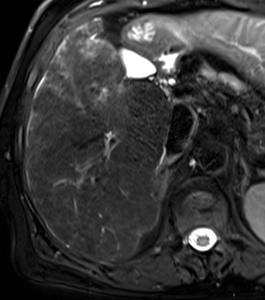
Hepatic MRI with an extracellular gadolinium agent, six matched axial images.
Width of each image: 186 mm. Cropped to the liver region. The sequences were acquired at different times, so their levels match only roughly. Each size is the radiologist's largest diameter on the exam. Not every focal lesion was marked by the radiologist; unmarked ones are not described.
Image 1: Fat-suppressed T2.
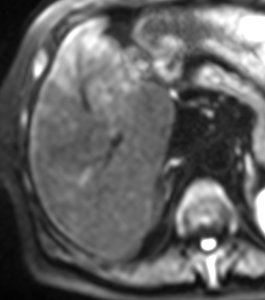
Image 2: Diffusion-weighted, high b-value (b = 600 s/mm²).
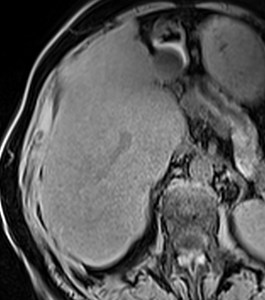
Image 3: Fat-suppressed T1 before contrast.
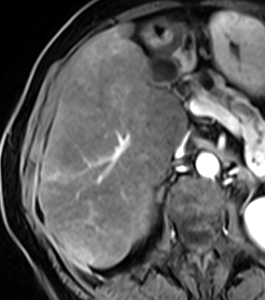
Image 4: Fat-suppressed T1, arterial phase.
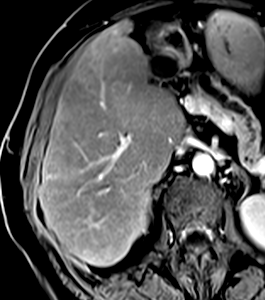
Image 5: Portal venous phase T1 with fat suppression.
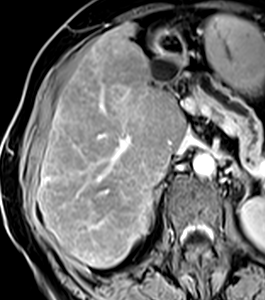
Image 6: Delayed phase T1 with fat suppression.
Conclusion: This patient had no HCC. Known cirrhosis.